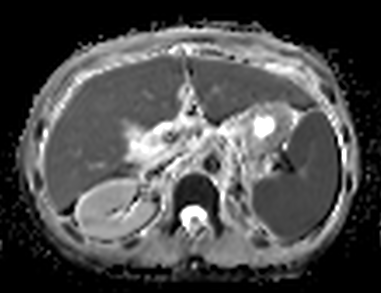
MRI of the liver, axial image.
ADC map.
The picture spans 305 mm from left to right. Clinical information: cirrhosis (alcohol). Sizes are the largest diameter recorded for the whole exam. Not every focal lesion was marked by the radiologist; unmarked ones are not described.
Impression: No hepatocellular carcinoma was diagnosed in this patient.